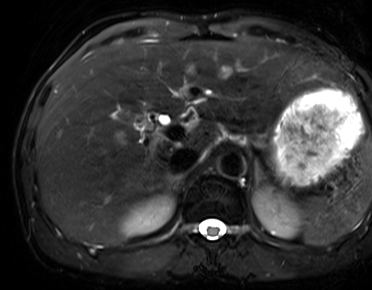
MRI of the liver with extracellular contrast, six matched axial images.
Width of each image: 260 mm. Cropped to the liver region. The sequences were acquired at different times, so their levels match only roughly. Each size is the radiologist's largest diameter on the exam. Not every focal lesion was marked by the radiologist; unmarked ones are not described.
Image 1 of 6: T2 fat-sat. A 14 mm segment 5 observation is hyperintense on T2.
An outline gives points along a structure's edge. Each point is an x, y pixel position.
The outline of the observation in segment 5 runs through (121, 129) (126, 134) (126, 142) (119, 142) (115, 138) (115, 133).
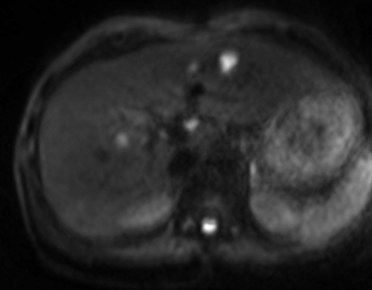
Image 2 of 6: Diffusion-weighted, high b-value (b = 600 s/mm²). The observation in segment 5 has high signal on high b-value diffusion. The outline of the observation in segment 5 runs through (121, 131) (129, 137) (127, 148) (119, 148) (114, 143) (116, 135).
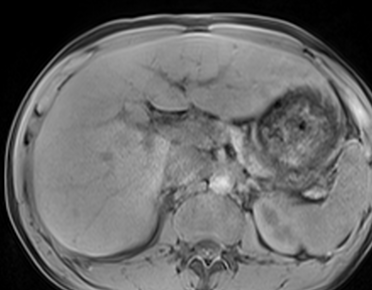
Image 3 of 6: Fat-suppressed T1 before contrast. The observation in segment 5 has nearly the same signal as the liver on pre-contrast T1. The outline of the observation in segment 5 runs through (117, 133) (123, 133) (126, 136) (127, 142) (125, 144) (118, 144) (116, 141).
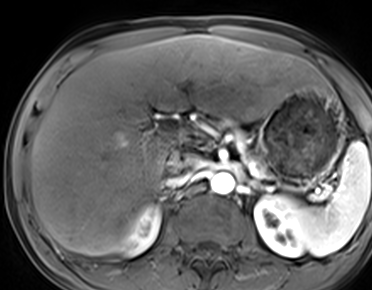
Image 4 of 6: Fat-suppressed T1, arterial phase. The observation in segment 5 is hyperenhancing in the arterial phase. The outline of the observation in segment 5 runs through (117, 131) (122, 131) (126, 137) (127, 144) (124, 147) (118, 147) (113, 142) (113, 133).
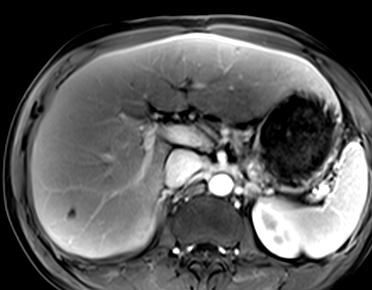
Image 5 of 6: Fat-suppressed T1, portal venous phase. The observation in segment 5 is partly darker than the liver in the portal venous phase (subtle washout) and has no enhancing capsule. Outline of the observation in segment 5: (119, 133) (126, 138) (126, 143) (124, 145) (115, 143) (114, 138).
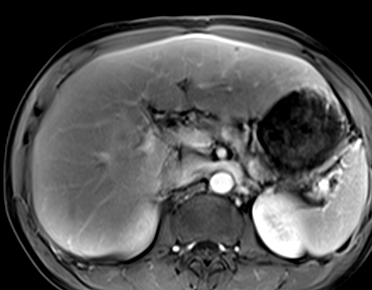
Image 6 of 6: T1 fat-sat after contrast, delayed phase. The observation in segment 5 washes out in the delayed phase. The outline of the observation in segment 5 runs through (119, 131) (124, 131) (126, 133) (126, 140) (117, 140) (117, 133).
Major features: arterial phase hyperenhancement and washout. LI-RADS category LR-5 (definitely HCC). Diagnosed as hepatocellular carcinoma on imaging. A further 18 mm segment 2 observation is also in view (LR-5, HCC by imaging). A further observation of 12 mm in segment 2 is also in view (LR-5, HCC by imaging).